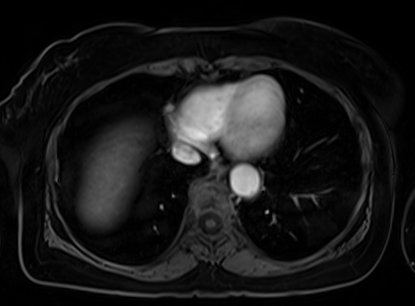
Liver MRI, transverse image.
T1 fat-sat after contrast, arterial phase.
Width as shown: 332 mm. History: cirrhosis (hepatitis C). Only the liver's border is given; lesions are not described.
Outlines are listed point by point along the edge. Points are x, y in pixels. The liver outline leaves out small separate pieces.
The outline of the liver runs through 122,116 138,116 147,120 152,126 153,139 139,162 130,187 126,207 119,220 113,227 108,229 98,229 90,226 83,220 79,209 79,197 84,168 97,136 103,129.